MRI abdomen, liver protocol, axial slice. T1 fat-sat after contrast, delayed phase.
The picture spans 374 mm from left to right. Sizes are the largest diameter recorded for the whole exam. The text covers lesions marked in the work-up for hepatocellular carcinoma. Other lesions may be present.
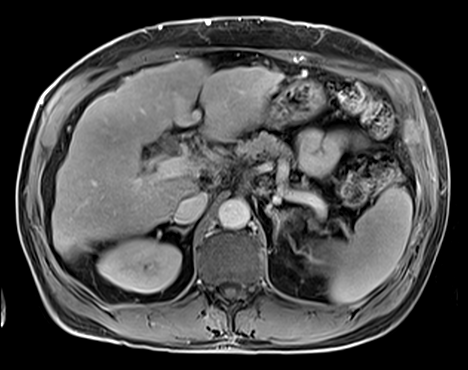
Description: There is a 16 mm observation in segment 3. It does not wash out in the delayed phase and has no enhancing capsule.